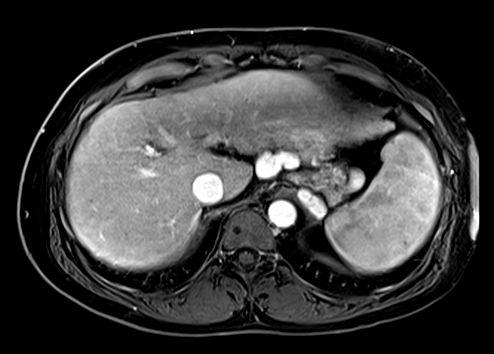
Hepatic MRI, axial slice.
Fat-suppressed T1, portal venous phase.
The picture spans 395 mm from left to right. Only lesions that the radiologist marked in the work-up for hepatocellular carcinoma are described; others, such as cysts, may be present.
- Findings: 37 mm mass in segment II. It is brighter than the liver in the portal venous phase and shows no capsule. The radiologist also recorded washout in the portal venous phase, which is hard to see on this image.
- Impression: With all sequences, the radiologist's category is LR-5 (definitely HCC). HCC by imaging criteria.